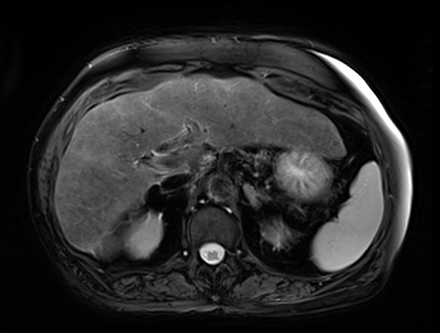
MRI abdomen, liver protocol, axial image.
T2 fat-sat.
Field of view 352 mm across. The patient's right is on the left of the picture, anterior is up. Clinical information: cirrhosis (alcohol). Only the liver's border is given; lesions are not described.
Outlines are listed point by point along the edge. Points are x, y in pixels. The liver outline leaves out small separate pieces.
The liver's border passes through (191, 78) (252, 81) (284, 101) (313, 110) (327, 119) (333, 127) (342, 142) (345, 153) (343, 155) (334, 155) (332, 153) (321, 152) (310, 147) (292, 146) (290, 144) (274, 143) (272, 141) (219, 143) (206, 132) (205, 128) (198, 121) (191, 120) (187, 124) (185, 132) (152, 147) (135, 159) (135, 165) (138, 168) (148, 171) (153, 177) (153, 182) (133, 205) (118, 214) (100, 240) (92, 248) (84, 249) (78, 246) (68, 236) (58, 215) (57, 180) (63, 160) (84, 118) (98, 107) (109, 104) (113, 101) (132, 95) (138, 95) (140, 93) (150, 92) (160, 86) (170, 84) (174, 81) (189, 80).